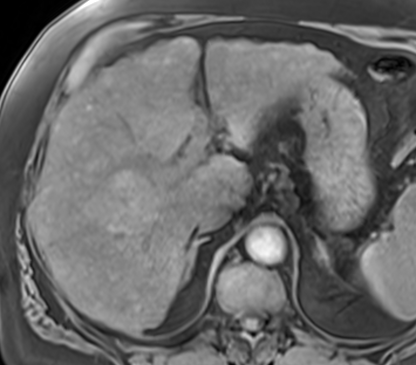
Liver MRI with gadolinium, seven axial images at one level of the liver.
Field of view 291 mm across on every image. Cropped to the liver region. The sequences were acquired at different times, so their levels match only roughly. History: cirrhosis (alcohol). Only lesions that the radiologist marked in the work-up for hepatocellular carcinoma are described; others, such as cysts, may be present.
Image 1 of 7: Pre-contrast T1 with fat suppression. The 1.5 cm segment IV lesion cannot be told from the liver on pre-contrast T1.
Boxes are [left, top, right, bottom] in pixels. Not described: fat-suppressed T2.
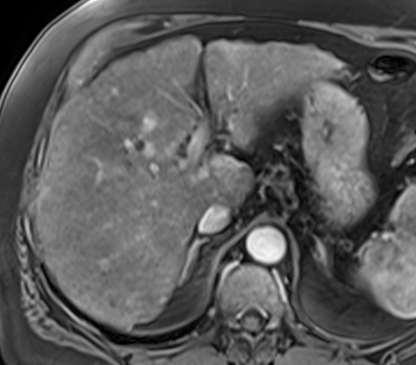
Image 2 of 7: Arterial phase T1 with fat suppression. The lesion in segment IV is hyperenhancing in the arterial phase. Bounding box of the lesion in segment IV: [144, 111, 157, 130].
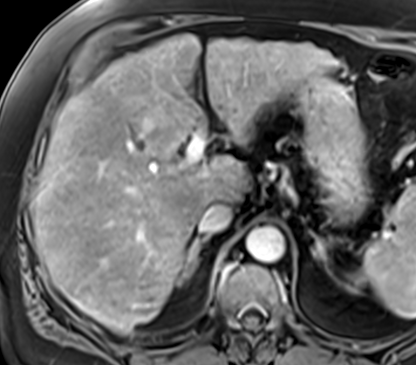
Image 3 of 7: T1 fat-sat after contrast, portal venous phase. The lesion in segment IV remains hyperintense to the liver in the portal venous phase without washout and has no enhancing capsule. Position of the lesion in segment IV: [143, 118, 155, 132].
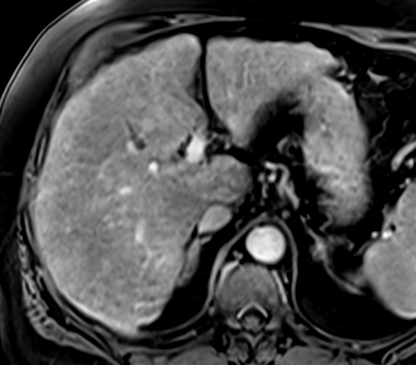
Image 4 of 7: T1 fat-sat after contrast, delayed phase. The lesion in segment IV is brighter than the liver in the delayed phase. Position of the lesion in segment IV: [143, 119, 154, 131].
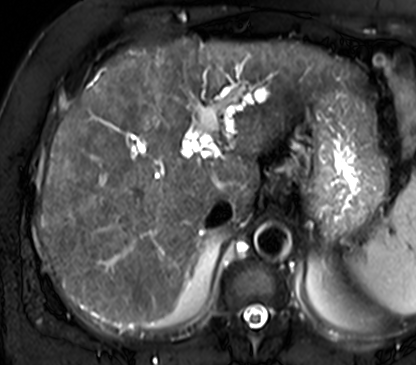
Image 5 of 7: Fat-suppressed T2.
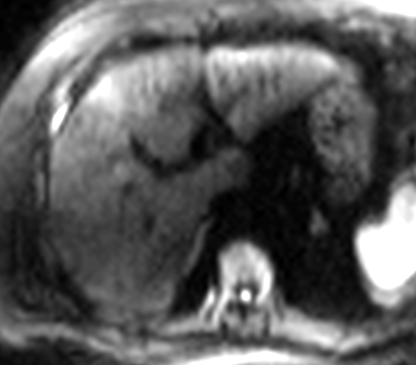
Image 6 of 7: DWI at high b-value (b = 800). The lesion in segment IV cannot be told from the liver on high b-value diffusion.
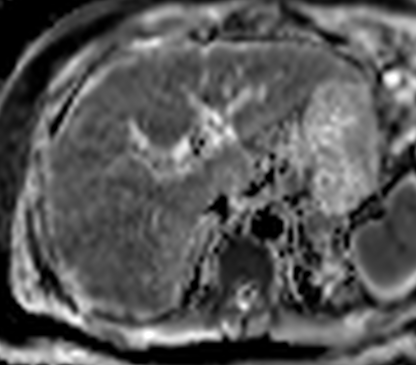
Image 7 of 7: Apparent diffusion coefficient map. The lesion in segment IV has no correlate on the ADC map.
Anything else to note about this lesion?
The radiologist also recorded washout in the delayed phase, which is hard to see on these images. No restricted diffusion is seen. It is cut away from its widest part on these views.
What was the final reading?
Lesion of 1.5 cm in segment IV. LR-4 (probably HCC). The major features alone would give LR-5; the radiologist chose one step lower. The radiologist's working diagnosis was a dysplastic nodule. A further 1.4 cm lesion in segment V is also in view (LR-5, HCC by imaging). A further 1.1 cm lesion in segment VII is also in view (LR-3, presumed dysplastic nodule).